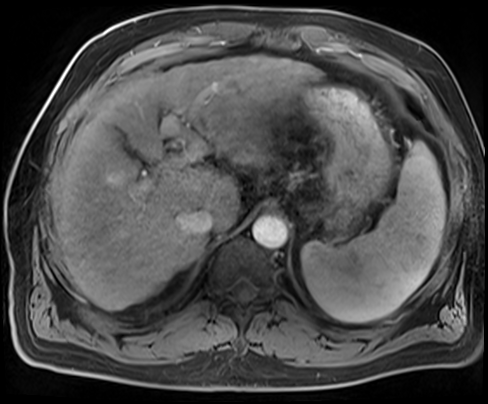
MRI of the liver, axial slice.
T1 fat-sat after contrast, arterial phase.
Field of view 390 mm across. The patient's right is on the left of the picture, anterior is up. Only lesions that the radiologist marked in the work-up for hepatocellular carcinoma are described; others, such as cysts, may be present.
{"findings": "This image shows a 1.8 cm observation in segment 5. It is brighter than the liver in the arterial phase.",
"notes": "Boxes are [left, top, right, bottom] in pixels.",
"position": "Bounding box of the observation: [107, 168, 124, 182].", "impression": "Reading of the full exam: LR-3, intermediate probability of malignancy. Biopsy showed well differentiated hepatocellular carcinoma."}